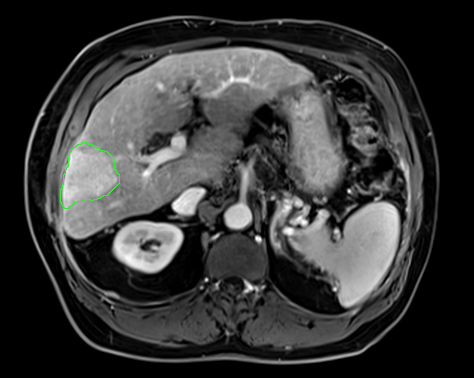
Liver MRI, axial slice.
Portal venous phase T1 with fat suppression.
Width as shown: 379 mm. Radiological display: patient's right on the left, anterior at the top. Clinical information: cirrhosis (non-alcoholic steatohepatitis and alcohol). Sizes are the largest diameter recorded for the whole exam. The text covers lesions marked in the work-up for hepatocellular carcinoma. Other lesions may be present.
FINDINGS: There is a 63 mm mass in segments 5, 6, 7 and 8. It remains hyperintense to the liver in the portal venous phase without washout and has no enhancing capsule.
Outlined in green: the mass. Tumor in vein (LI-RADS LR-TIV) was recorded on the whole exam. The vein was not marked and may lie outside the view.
Summary: Biopsy: hepatocellular carcinoma.